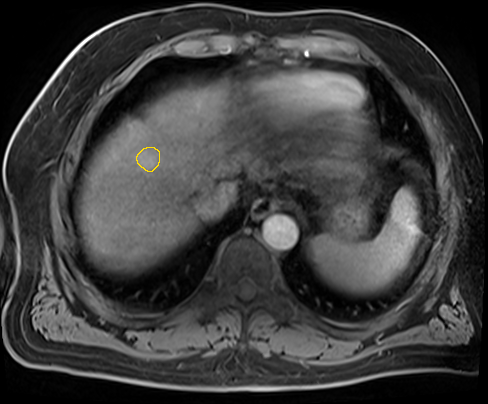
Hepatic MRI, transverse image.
Fat-suppressed T1, arterial phase.
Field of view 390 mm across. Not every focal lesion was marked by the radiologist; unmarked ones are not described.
FINDINGS: There is a nodule of 15 mm in segment 8. It is hyperenhancing in the arterial phase.
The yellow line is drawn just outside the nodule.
Impression: On the whole exam it was read as LR-3 (intermediate probability of malignancy). Recorded as a presumed dysplastic nodule; not diagnosed as HCC.